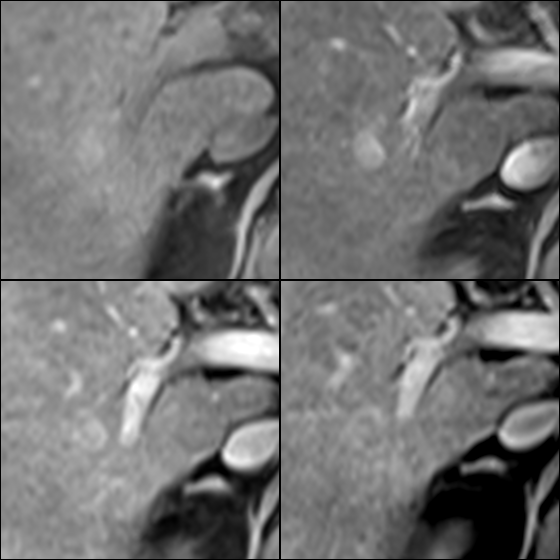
Liver MRI with extracellular contrast, a panel of four enlarged axial views of the same region.
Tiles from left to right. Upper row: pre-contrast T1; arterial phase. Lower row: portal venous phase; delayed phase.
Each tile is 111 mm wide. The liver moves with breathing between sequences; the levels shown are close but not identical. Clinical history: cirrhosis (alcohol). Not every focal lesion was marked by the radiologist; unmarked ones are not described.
Reading: There is a lesion of 17 mm in segment 6. It is brighter than the liver on pre-contrast T1. It is hyperenhancing in the arterial phase. It is about isointense to the liver in the portal venous phase. It is about isointense to the liver in the delayed phase and is bordered by an enhancing capsule. The radiologist also recorded washout, which is at most subtle on these views.
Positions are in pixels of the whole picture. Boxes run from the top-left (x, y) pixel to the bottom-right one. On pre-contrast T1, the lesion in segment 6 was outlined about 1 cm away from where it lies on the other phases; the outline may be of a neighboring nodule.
On the arterial phase tile, the lesion lies within (356, 131) to (384, 169). On the portal venous phase tile, the lesion lies within (77, 412) to (103, 448).
Conclusion: 17 mm segment 6 lesion. Major LI-RADS features recorded: arterial phase hyperenhancement, washout and an enhancing capsule. LI-RADS LR-5. Diagnosed as hepatocellular carcinoma on imaging.